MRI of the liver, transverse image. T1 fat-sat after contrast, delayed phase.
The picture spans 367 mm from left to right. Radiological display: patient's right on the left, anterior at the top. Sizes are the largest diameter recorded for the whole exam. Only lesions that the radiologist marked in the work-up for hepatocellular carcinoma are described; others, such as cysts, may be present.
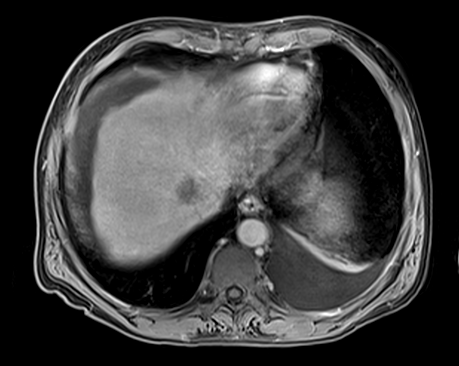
Description: This image shows a 28 mm lesion in segment 8. It is darker than the liver in the delayed phase. This slice passes off its center. The radiologist also recorded an enhancing capsule in the delayed phase.
Summary: Reading of the full exam: LI-RADS category LR-5 (definitely HCC). Biopsy: hepatocellular carcinoma.